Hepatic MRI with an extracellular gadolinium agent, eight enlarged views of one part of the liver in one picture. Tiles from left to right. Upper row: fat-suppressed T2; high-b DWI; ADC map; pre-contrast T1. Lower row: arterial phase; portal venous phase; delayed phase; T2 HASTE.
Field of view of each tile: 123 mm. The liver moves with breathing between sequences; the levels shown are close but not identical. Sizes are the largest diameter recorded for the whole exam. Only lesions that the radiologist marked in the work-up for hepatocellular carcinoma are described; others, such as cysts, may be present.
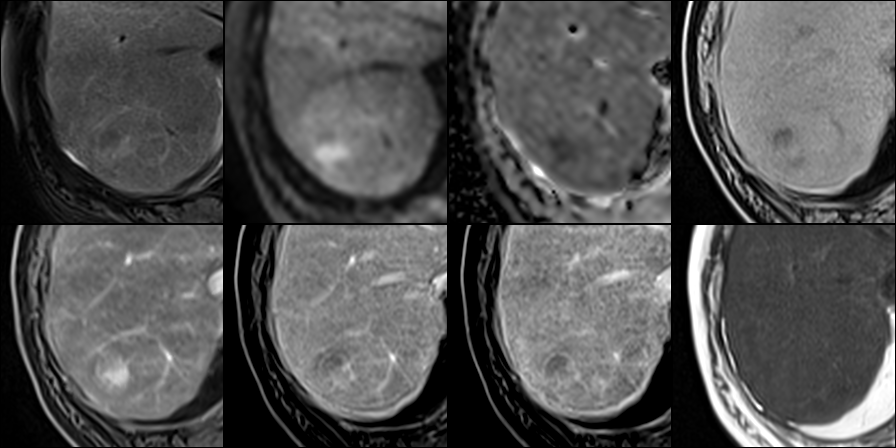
A 30 mm segment 7 lesion is seen. It is about isointense to the liver on T2. It is dark on the ADC map. It enhances more than the liver in the arterial phase. It is darker than the liver in the portal venous phase (washout). It is darker than the liver in the delayed phase (washout). An enhancing capsule was recorded for this lesion. These views pass off its widest part.
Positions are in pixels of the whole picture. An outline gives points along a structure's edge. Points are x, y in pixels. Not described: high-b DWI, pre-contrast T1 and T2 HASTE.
On the fat-suppressed T2 tile, the outline of the lesion runs through 105,129 111,132 117,130 124,139 124,157 120,163 107,161 99,150 99,141. Major LI-RADS features recorded: arterial phase hyperenhancement, washout and an enhancing capsule. Further features on the exam: fat in the lesion. LR-5, definitely HCC. HCC by imaging criteria.